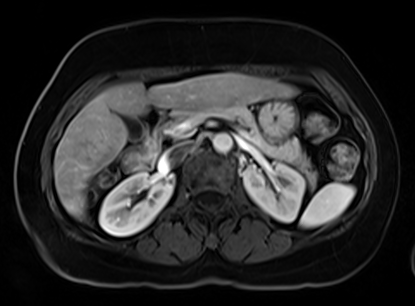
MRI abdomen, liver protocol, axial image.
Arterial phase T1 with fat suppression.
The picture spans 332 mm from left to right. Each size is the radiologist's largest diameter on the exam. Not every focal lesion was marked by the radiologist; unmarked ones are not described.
Description: There is a 47 mm segment 5 lesion. It has nearly the same signal as the liver in the arterial phase. This slice passes off its center. The radiologist also recorded arterial phase hyperenhancement, which is hard to see on this image.
Impression: On the whole exam it was read as LI-RADS category LR-5 (definitely HCC). Tissue diagnosis: well differentiated HCC.